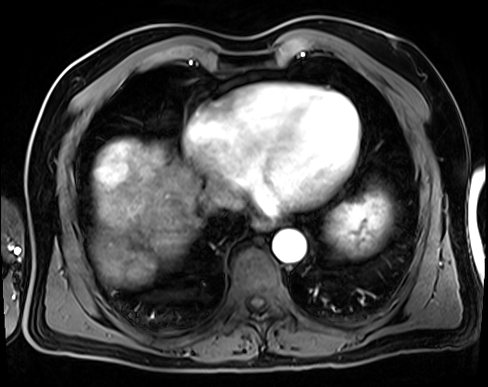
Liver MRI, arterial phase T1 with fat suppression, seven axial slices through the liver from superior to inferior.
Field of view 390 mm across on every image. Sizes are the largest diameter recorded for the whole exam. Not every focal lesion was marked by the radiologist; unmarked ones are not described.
1. A 70 mm segment VIII observation enhances more than the liver in the arterial phase.
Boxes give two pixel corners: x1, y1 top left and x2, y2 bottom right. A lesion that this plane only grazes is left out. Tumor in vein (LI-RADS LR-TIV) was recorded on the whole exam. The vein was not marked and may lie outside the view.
Bounding box of the observation: x1=97 y1=143 x2=163 y2=193.
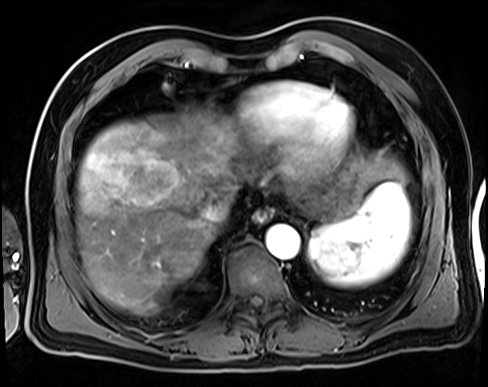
2. The observation is seen again. Bounding box of the observation: x1=86 y1=133 x2=176 y2=204.
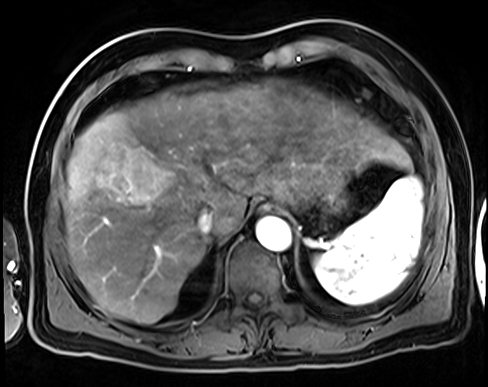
3. The observation is seen again. Bounding box of the observation: x1=93 y1=139 x2=175 y2=203.
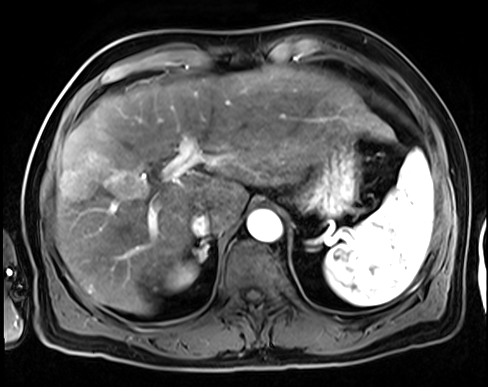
4.
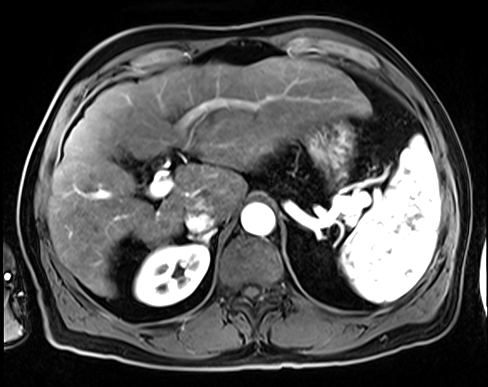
5.
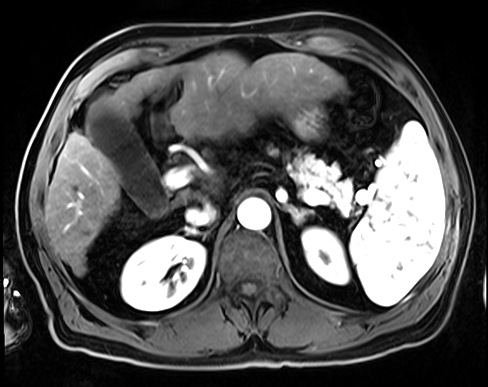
6.
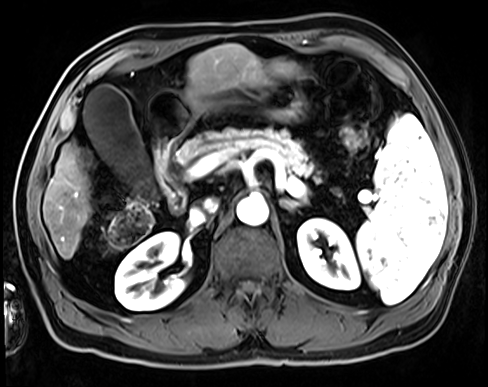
7.
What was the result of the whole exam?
One lesion marked on this exam: 70 mm observation in segment VIII, recorded as HCC. Infiltrative tumor, beyond early stage by the Barcelona criteria. Background: cirrhosis. Background liver as recorded for the exam: moderate cirrhotic distortion.